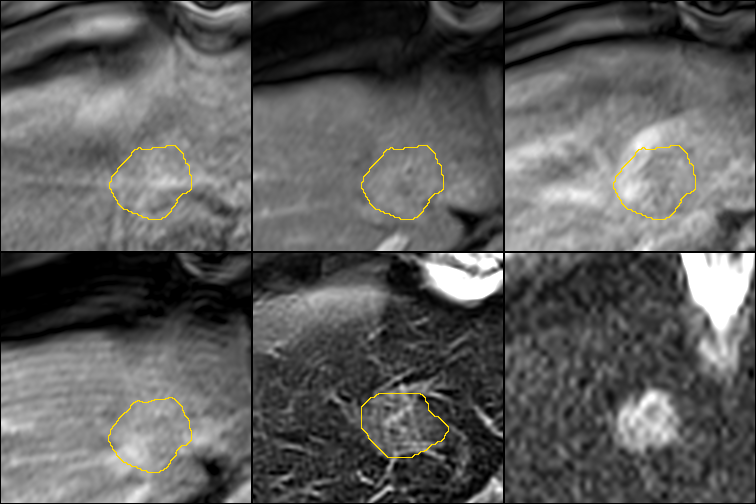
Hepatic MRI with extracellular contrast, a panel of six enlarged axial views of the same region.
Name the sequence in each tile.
Top row, left to right: pre-contrast T1; arterial phase; portal venous phase. Bottom row: delayed phase; fat-suppressed T2; high-b DWI.
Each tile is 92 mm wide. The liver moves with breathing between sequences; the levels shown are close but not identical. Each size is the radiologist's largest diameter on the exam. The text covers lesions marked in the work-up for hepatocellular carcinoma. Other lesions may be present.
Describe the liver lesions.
This image shows a lesion in segments 2 and 4. It has high signal on pre-contrast T1. It is hyperenhancing in the arterial phase. It is partly darker than the liver in the portal venous phase (subtle washout) and is bordered by an enhancing capsule. It is brighter than the liver in the delayed phase. It is mildly hyperintense on T2. These views pass off its widest part.
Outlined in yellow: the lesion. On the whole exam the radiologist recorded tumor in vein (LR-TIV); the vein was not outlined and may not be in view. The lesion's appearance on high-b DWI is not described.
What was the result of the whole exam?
Lesion in segments 2 and 4. Tissue diagnosis: well differentiated HCC.